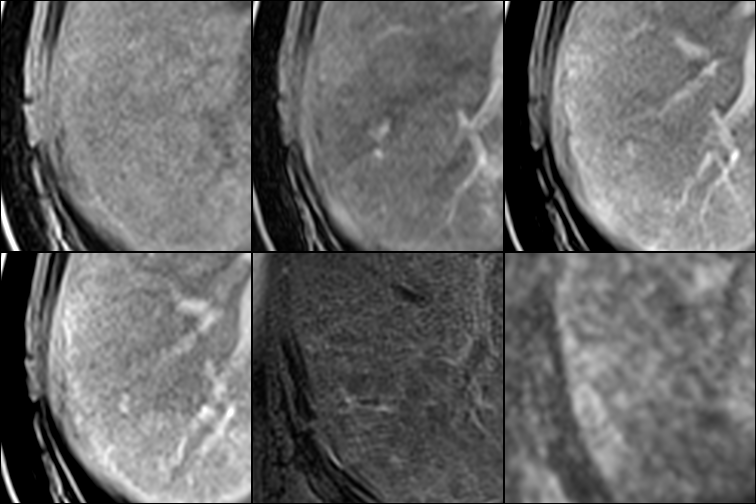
Hepatic MRI with gadolinium, a panel of six enlarged axial views of the same region.
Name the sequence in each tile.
Top row, left to right: pre-contrast T1; arterial phase; portal venous phase. Bottom row: delayed phase; fat-suppressed T2; high-b DWI.
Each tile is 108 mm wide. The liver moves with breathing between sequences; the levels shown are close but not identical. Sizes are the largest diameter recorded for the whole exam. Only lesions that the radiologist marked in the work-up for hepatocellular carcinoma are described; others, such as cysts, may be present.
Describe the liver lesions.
This image shows a 12 mm segment 7 lesion. It is hyperenhancing in the arterial phase. It is not visible on pre-contrast T1, in the portal venous phase, in the delayed phase, on T2 or on high b-value diffusion. It is small, is seen only after contrast and enhances in the arterial phase without washout, which fits nodule-like arterial phase hyperenhancement (NAPH).
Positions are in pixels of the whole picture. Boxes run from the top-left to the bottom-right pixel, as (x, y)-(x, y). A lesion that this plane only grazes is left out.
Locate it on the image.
On the arterial phase tile, the lesion lies within (368, 124)-(385, 141).
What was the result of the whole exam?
Lesion of 12 mm in segment 7. Major LI-RADS features recorded: arterial phase hyperenhancement. LI-RADS category LR-3 (intermediate probability of malignancy). The radiologist's working diagnosis was a dysplastic nodule.